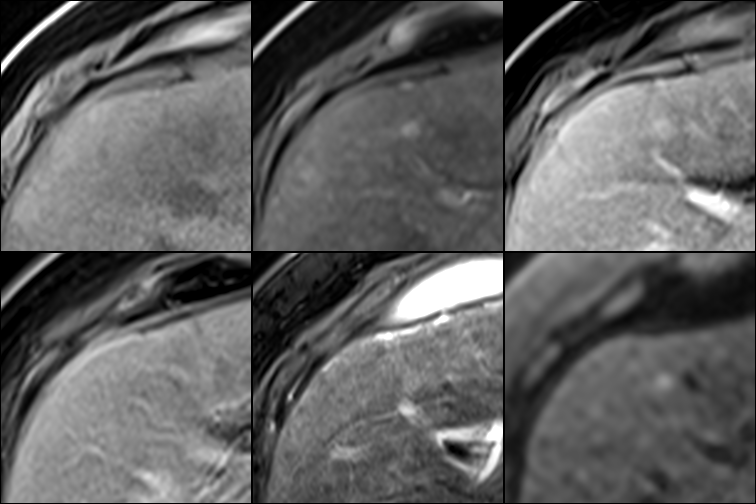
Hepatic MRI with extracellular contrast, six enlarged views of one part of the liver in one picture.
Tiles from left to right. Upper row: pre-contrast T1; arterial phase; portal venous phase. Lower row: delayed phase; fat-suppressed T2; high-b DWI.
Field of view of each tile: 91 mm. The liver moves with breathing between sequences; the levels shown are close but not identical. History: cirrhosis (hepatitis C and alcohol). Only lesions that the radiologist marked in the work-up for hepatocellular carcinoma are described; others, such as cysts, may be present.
An observation of 9 mm in segment 8 is seen. It enhances more than the liver in the arterial phase. It shows no washout in the portal venous phase and has no enhancing capsule. It is mildly hyperintense on T2. It is hyperintense on high b-value diffusion. It is not visible on pre-contrast T1 or in the delayed phase.
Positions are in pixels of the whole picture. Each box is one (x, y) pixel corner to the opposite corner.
On the arterial phase tile, the observation lies within (401, 121) to (420, 138). Major LI-RADS features recorded: arterial phase hyperenhancement. LR-4, probably HCC. The major features alone give LR-3; ancillary features allow a step up to LR-4. The radiologist's working diagnosis was a dysplastic nodule.